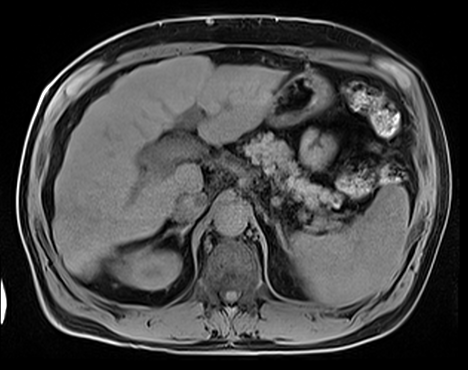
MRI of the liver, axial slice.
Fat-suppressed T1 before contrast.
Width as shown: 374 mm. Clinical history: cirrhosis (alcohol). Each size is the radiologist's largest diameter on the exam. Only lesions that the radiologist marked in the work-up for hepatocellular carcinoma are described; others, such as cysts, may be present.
{"findings": "There is a 16 mm nodule in segment III. It is about isointense to the liver on pre-contrast T1.",
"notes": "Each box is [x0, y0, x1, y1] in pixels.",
"position": "Bounding box of the nodule: [206, 102, 220, 116].", "impression": "With all sequences, the radiologist's category is LI-RADS LR-4. Biopsy: moderately differentiated hepatocellular carcinoma."}